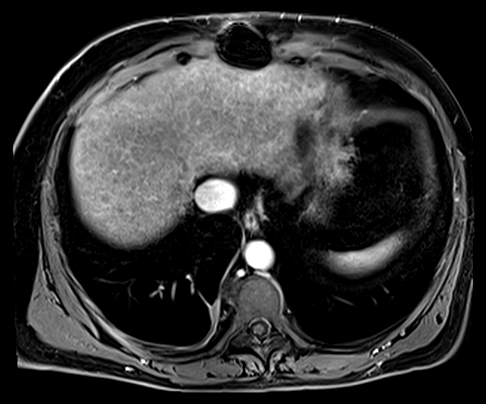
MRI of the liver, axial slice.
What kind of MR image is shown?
Fat-suppressed T1, portal venous phase.
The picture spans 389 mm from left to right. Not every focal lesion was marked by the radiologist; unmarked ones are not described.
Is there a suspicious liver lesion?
No HCC was found on this exam. Background: cirrhosis.